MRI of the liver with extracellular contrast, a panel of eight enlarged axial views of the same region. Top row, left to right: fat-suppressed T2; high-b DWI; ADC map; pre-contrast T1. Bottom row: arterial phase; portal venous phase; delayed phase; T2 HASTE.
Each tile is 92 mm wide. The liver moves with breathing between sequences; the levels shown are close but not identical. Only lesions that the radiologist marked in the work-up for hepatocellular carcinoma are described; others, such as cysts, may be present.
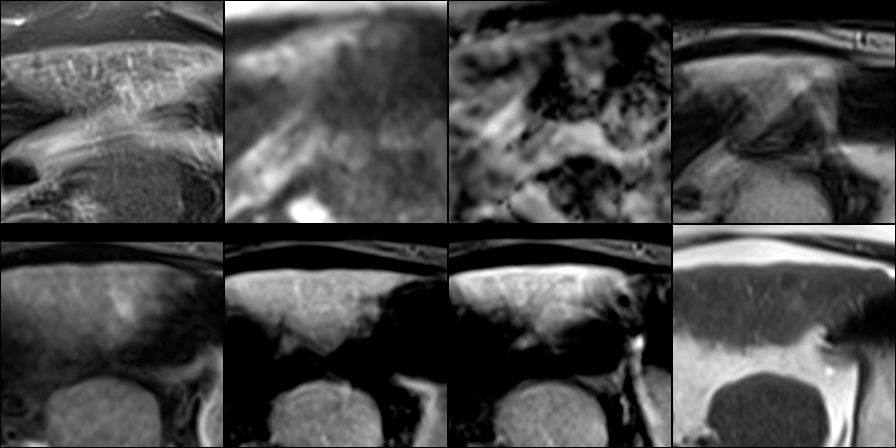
Findings: A 12 mm segment III nodule is seen. It is slightly brighter than the liver on T2. It is visible on pre-contrast T1. It is hyperenhancing in the arterial phase. It is darker than the liver in the portal venous phase (washout) and has no enhancing capsule. It washes out in the delayed phase. It cannot be told from the liver on high b-value diffusion or on the ADC map. No restricted diffusion is seen.
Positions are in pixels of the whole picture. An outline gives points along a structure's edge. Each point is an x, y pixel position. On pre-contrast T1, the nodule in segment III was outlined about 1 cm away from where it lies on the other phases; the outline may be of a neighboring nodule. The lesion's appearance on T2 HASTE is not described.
Outline of the nodule on the delayed phase tile: (567, 292) (573, 292) (577, 296) (581, 309) (577, 316) (573, 316) (566, 306).
IMPRESSION: 12 mm nodule in segment III. Major LI-RADS features recorded: arterial phase hyperenhancement and washout. LR-5 (definitely HCC). HCC by imaging criteria.